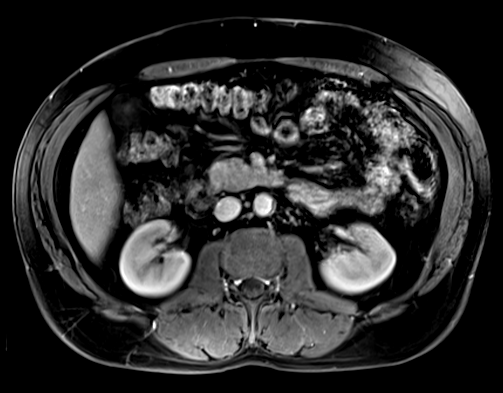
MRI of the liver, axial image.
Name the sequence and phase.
T1 fat-sat after contrast, portal venous phase.
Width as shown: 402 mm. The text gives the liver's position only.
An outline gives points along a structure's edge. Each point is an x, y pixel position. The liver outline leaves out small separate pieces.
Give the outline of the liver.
Liver outline: (98, 122) (103, 138) (104, 165) (113, 186) (113, 202) (103, 240) (96, 256) (93, 256) (83, 244) (83, 241) (77, 231) (72, 216) (72, 203) (73, 181) (75, 178) (77, 162) (86, 141).